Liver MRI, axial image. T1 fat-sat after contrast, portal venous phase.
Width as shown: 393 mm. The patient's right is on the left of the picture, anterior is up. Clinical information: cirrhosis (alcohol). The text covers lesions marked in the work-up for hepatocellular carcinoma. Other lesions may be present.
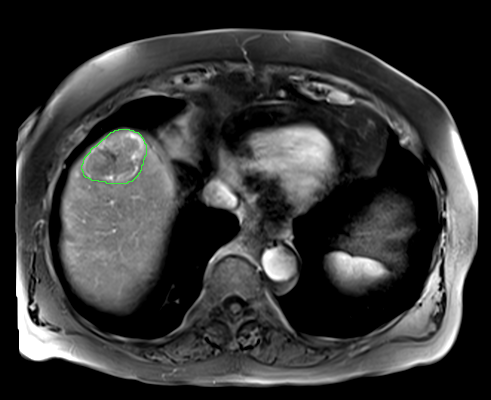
There is a 5.7 cm segment VIII lesion. It washes out in the portal venous phase and is bordered by an enhancing capsule.
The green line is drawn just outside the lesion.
With all sequences, the radiologist's category is LI-RADS category LR-5 (definitely HCC). Diagnosed as hepatocellular carcinoma on imaging.